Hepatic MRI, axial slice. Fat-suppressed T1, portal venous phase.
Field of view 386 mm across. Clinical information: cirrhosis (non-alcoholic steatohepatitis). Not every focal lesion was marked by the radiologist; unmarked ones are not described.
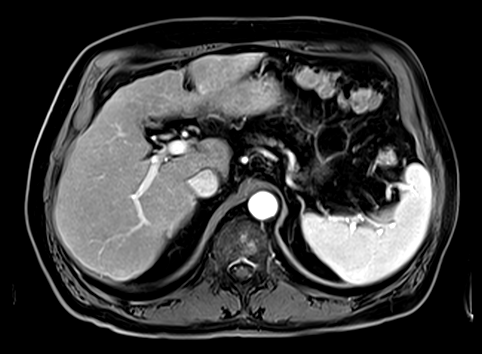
Reading: There is a 10 mm nodule in segment III. It is brighter than the liver in the portal venous phase. This slice passes off its center. The radiologist also recorded an enhancing capsule in the portal venous phase. Washout in the portal venous phase was recorded for this lesion but is not obvious on this image.
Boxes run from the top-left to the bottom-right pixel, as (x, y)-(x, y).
Bounding box of the nodule: (200, 85)-(205, 92).
Conclusion: With all sequences, the radiologist's category is LR-5 (definitely HCC). HCC by imaging criteria.